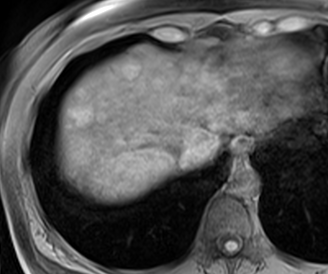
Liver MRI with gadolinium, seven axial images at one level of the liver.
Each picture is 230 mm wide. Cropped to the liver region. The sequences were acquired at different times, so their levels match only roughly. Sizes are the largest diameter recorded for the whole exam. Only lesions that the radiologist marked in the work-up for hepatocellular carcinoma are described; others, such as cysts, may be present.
(1/7) Pre-contrast T1 with fat suppression. A 1.2 cm segment IV lesion has high signal on pre-contrast T1.
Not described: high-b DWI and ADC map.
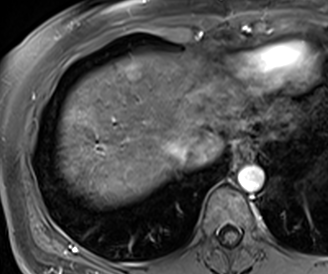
(2/7) Arterial phase T1 with fat suppression. The lesion in segment IV is brighter than the liver in the arterial phase.
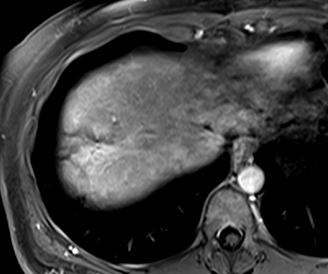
(3/7) T1 fat-sat after contrast, portal venous phase. The lesion in segment IV has no correlate in the portal venous phase.
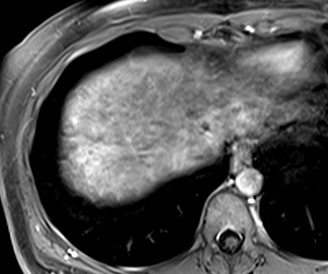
(4/7) Fat-suppressed T1, delayed phase. The lesion in segment IV has no correlate in the delayed phase.
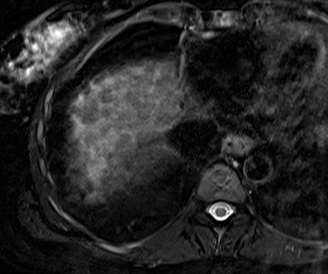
(5/7) T2 fat-sat. The lesion in segment IV is not visible on T2.
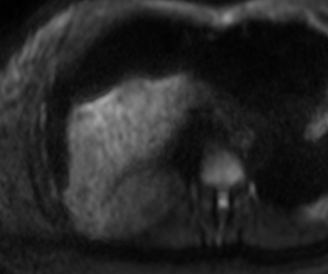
(6/7) DWI at high b-value, b600.
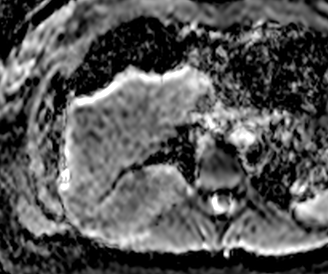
(7/7) Apparent diffusion coefficient map.
Major LI-RADS features recorded: arterial phase hyperenhancement. LR-3 (intermediate probability of malignancy). Recorded as a presumed dysplastic nodule; not diagnosed as HCC. Also in view: a 1.6 cm lesion in segment VIII (LR-5, HCC by imaging).